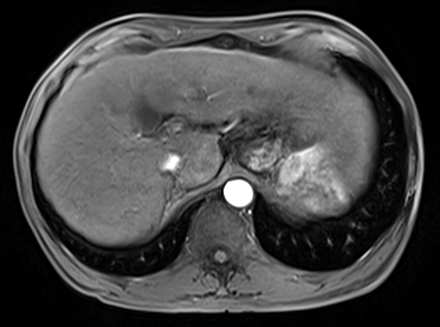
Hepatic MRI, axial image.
Fat-suppressed T1, arterial phase.
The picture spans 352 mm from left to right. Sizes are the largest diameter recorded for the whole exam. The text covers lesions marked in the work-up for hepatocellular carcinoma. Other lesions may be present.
Description: This image shows a lesion of 17 mm in segment I. It shows arterial phase hyperenhancement. This slice passes off its center.